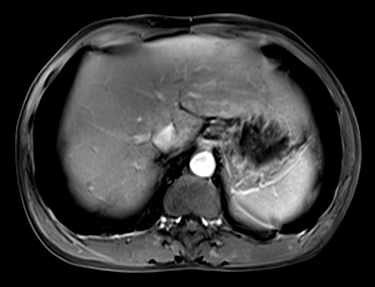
MRI abdomen, liver protocol, fat-suppressed T1, portal venous phase, series of eight axial images through the liver, cranial to caudal.
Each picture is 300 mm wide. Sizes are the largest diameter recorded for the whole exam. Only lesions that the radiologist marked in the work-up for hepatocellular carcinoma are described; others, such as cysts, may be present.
(1/8) A lesion of 10 mm in segment VII is about isointense to the liver in the portal venous phase and shows no capsule.
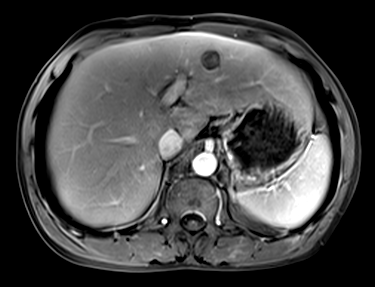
(2/8) An 18 mm lesion in segment II is darker than the liver in the portal venous phase (washout).
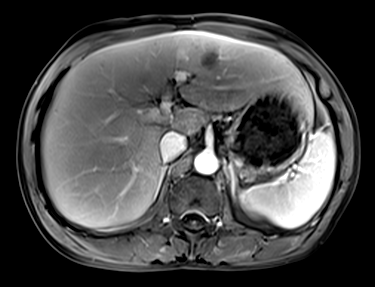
(3/8) A lesion of 12 mm in segment II is brighter than the liver in the portal venous phase and has no enhancing capsule. The 18 mm lesion in segment II is seen again.
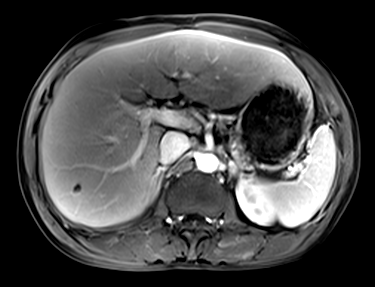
(4/8) A 14 mm lesion in segment V shows subtle washout in the portal venous phase and shows no capsule.
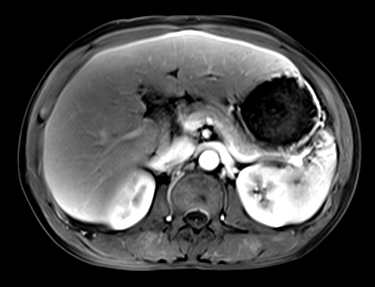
(5/8)
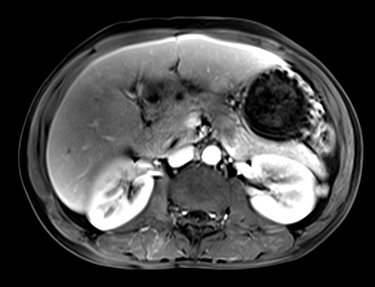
(6/8)
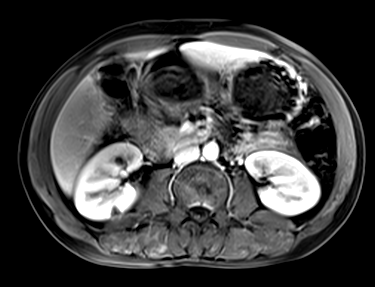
(7/8)
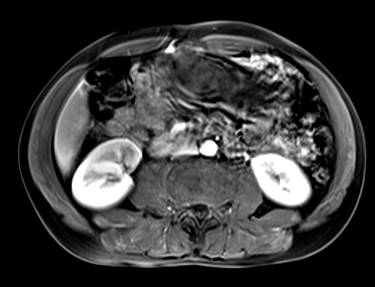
(8/8)
Summary: Marked on the whole exam (four): 18 mm lesion in segment II, LR-5, HCC by imaging; lesion of 14 mm in segment V, LR-5, HCC by imaging; 10 mm lesion in segment VII, LR-5, HCC by imaging; 12 mm segment II lesion, LR-5, HCC by imaging. Multiple tumors, beyond early stage by the Barcelona criteria. Known cirrhosis. Background liver as recorded for the exam: mild cirrhotic distortion.